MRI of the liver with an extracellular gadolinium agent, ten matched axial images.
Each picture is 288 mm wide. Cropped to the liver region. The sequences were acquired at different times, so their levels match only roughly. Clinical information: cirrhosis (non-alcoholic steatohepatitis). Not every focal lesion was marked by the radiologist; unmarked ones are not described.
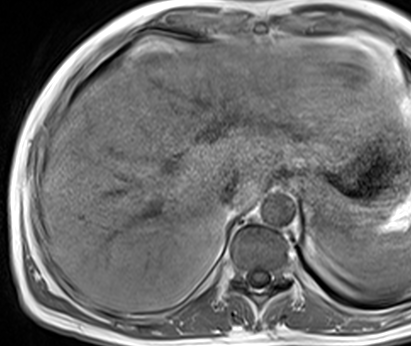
(1/10) In-phase T1.
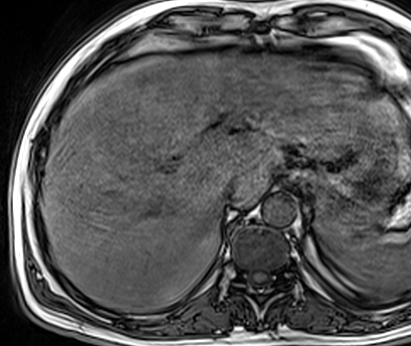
(2/10) T1 out-of-phase.
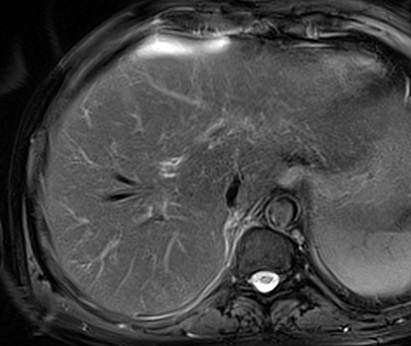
(3/10) T2 fat-sat.
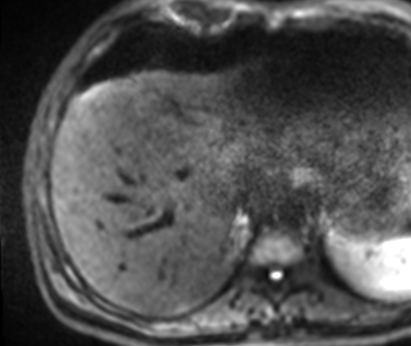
(4/10) DWI at high b-value (b = 800 s/mm²).
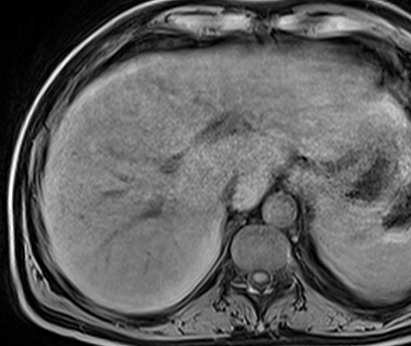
(5/10) Pre-contrast T1 with fat suppression.
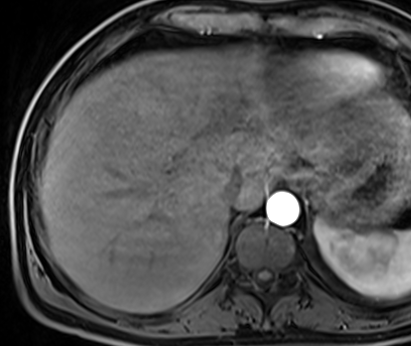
(6/10) First of three arterial acquisitions.
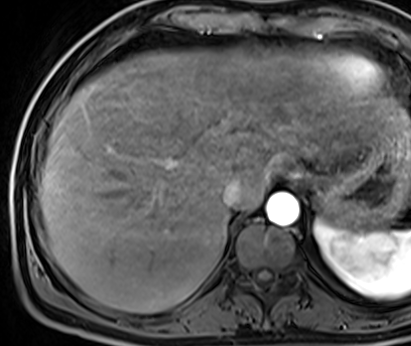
(7/10) Arterial phase, second of three in one breath-hold.
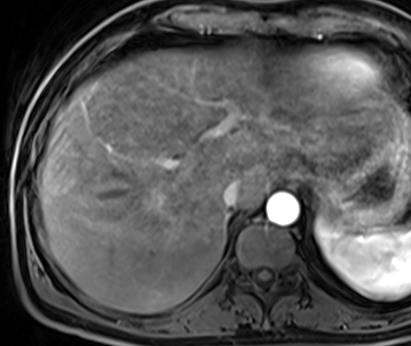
(8/10) Third of three arterial acquisitions.
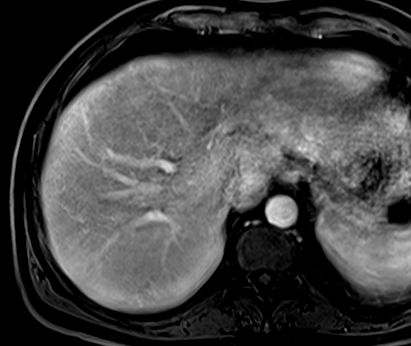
(9/10) Fat-suppressed T1, portal venous phase.
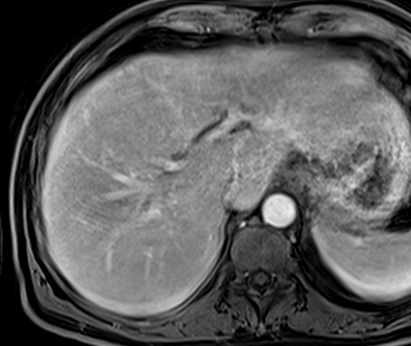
(10/10) T1 fat-sat after contrast, delayed phase.
No HCC was found on this exam.